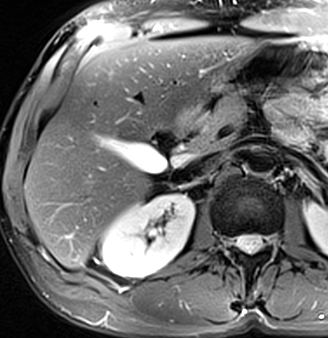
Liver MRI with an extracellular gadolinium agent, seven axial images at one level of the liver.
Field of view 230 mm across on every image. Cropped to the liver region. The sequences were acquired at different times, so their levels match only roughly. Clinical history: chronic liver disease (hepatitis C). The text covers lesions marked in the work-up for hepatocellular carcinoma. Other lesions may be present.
(1/7) T2 fat-sat.
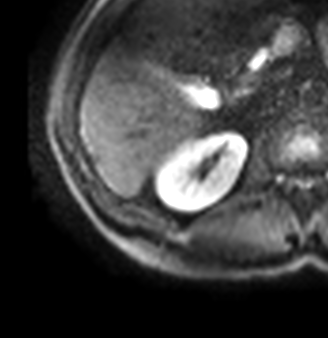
(2/7) DWI at high b-value, b800.
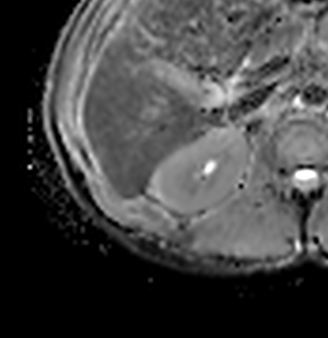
(3/7) Apparent diffusion coefficient map.
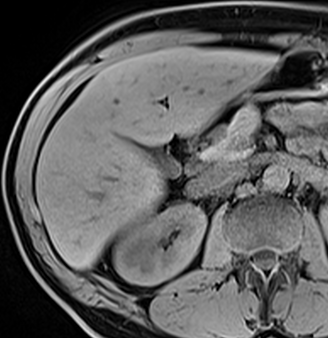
(4/7) Unenhanced T1 fat-sat.
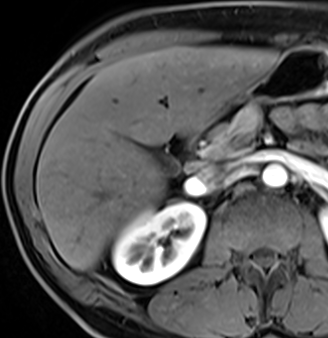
(5/7) Fat-suppressed T1, arterial phase.
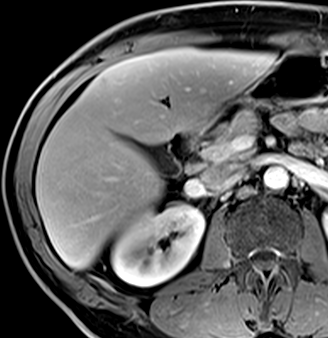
(6/7) T1 fat-sat after contrast, portal venous phase.
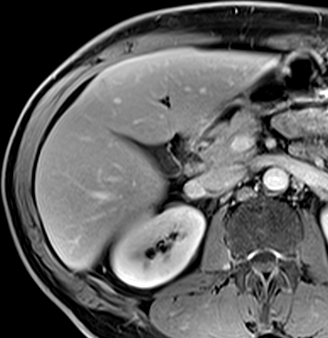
(7/7) T1 fat-sat after contrast, delayed phase.
- Impression: No HCC was found on this exam.